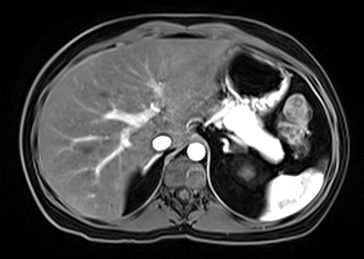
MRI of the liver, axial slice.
Arterial phase T1 with fat suppression.
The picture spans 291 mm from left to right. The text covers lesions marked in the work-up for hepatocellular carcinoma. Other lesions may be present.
{"impression": "No hepatocellular carcinoma was diagnosed in this patient. Chronic liver disease without cirrhosis."}